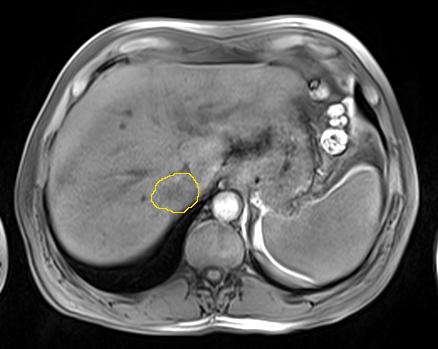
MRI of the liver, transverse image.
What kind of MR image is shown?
Unenhanced T1 fat-sat.
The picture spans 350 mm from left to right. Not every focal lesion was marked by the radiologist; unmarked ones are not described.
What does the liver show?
There is a 32 mm segment 7 observation. It is darker than the liver on pre-contrast T1.
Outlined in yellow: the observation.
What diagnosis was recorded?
With all sequences, the radiologist's category is LR-5, definitely HCC. Biopsy showed moderately differentiated hepatocellular carcinoma.